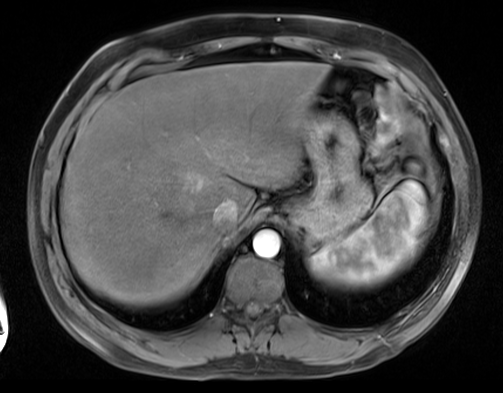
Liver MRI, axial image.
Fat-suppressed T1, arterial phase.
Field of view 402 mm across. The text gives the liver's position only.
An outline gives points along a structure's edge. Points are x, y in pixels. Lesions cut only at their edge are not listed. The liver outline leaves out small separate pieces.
The liver's border passes through 269,65 314,66 324,70 324,73 316,81 303,104 294,141 294,165 290,173 281,179 266,183 254,183 241,174 230,170 220,172 223,179 234,186 251,191 253,196 247,208 240,216 240,200 236,196 225,196 216,201 208,214 208,219 210,223 225,236 213,247 200,269 172,293 155,300 132,300 126,297 110,294 85,280 73,262 69,252 63,227 62,209 65,185 76,148 85,133 91,127 97,114 111,100 122,93 141,84 149,83 158,79 184,77 195,75 197,73.